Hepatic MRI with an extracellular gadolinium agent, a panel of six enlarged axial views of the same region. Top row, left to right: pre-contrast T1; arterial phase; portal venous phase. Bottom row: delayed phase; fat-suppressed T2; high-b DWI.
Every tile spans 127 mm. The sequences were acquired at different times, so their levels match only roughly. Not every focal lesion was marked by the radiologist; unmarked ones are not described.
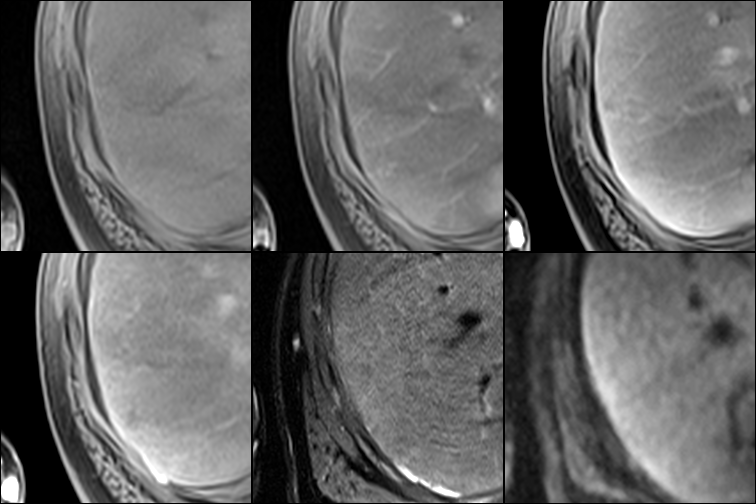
Findings: There is a lesion of 13 mm in segment 7. It is brighter than the liver in the arterial phase. It has nearly the same signal as the liver in the portal venous phase and has an enhancing capsule. It is darker than the liver in the delayed phase (washout). It has no correlate on pre-contrast T1, on T2 or on high b-value diffusion.
Conclusion: 13 mm segment 7 lesion. Major LI-RADS features recorded: arterial phase hyperenhancement, washout and an enhancing capsule. LR-5 (definitely HCC). HCC by imaging criteria.